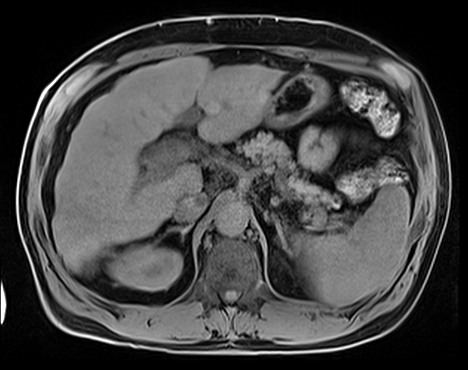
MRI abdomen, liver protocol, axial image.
Fat-suppressed T1 before contrast.
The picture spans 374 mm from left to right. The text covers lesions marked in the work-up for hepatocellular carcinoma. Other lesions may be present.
There is a 16 mm nodule in segment III. It is visible on pre-contrast T1. On the whole exam it was read as LI-RADS category LR-4 (probably HCC). Biopsy showed moderately differentiated hepatocellular carcinoma.